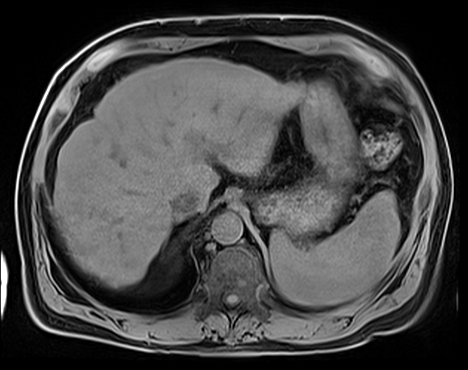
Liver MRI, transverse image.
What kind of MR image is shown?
Fat-suppressed T1 before contrast.
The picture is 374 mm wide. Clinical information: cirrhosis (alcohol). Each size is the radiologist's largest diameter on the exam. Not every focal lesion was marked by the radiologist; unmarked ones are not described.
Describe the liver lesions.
12 mm segment VIII observation. It is hypointense on pre-contrast T1. This slice passes off its center.
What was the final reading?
Reading of the full exam: LR-2, probably benign. Recorded as a hemangioma.